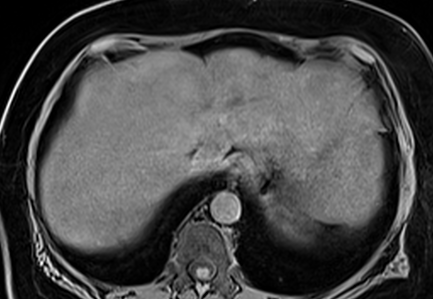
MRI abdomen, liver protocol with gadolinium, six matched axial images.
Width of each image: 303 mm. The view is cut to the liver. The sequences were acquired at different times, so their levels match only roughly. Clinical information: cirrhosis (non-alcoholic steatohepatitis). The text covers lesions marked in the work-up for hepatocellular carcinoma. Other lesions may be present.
Image 1 of 6: Fat-suppressed T1 before contrast.
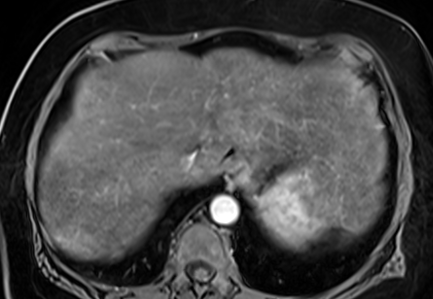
Image 2 of 6: T1 fat-sat after contrast, arterial phase.
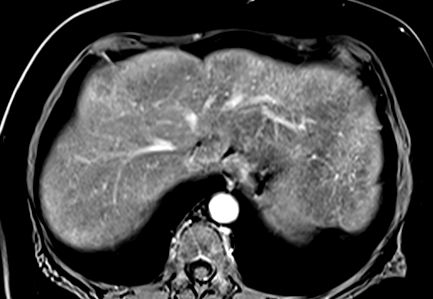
Image 3 of 6: Portal venous phase T1 with fat suppression.
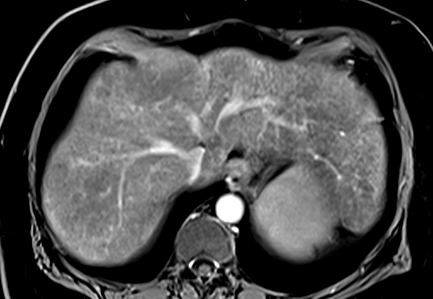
Image 4 of 6: Fat-suppressed T1, delayed phase.
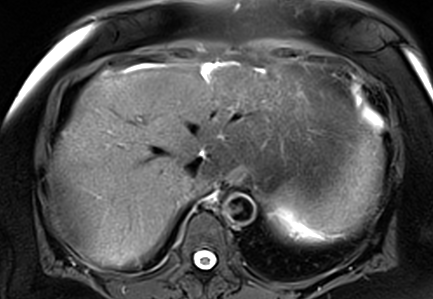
Image 5 of 6: Fat-suppressed T2.
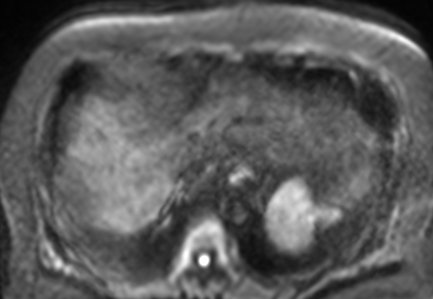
Image 6 of 6: Diffusion-weighted, high b-value (b = 800 s/mm²).
Summary: No hepatocellular carcinoma was diagnosed in this patient.